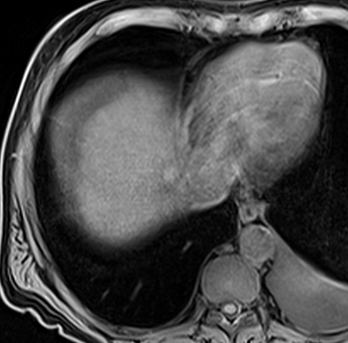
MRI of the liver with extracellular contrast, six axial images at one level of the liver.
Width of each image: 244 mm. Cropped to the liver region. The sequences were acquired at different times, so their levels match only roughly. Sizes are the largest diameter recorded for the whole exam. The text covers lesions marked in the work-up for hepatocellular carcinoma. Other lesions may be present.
(1/6) Fat-suppressed T1 before contrast. A 16 mm segment VIII observation is brighter than the liver on pre-contrast T1.
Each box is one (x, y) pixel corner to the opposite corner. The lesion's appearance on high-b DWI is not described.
The observation lies within (164, 169) to (176, 180).
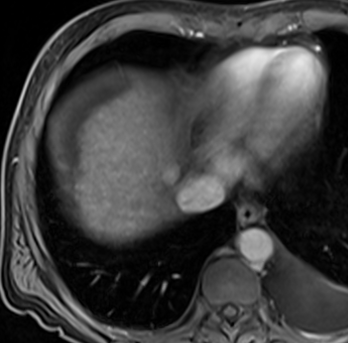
(2/6) T1 fat-sat after contrast, arterial phase. The observation is brighter than the liver in the arterial phase. Bounding box of the observation: (164, 165) to (179, 185).
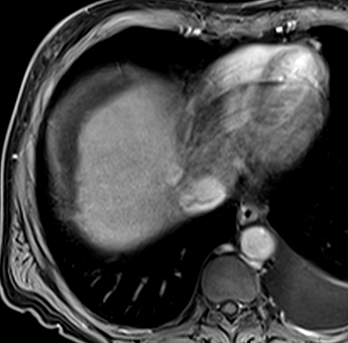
(3/6) Portal venous phase T1 with fat suppression. The observation is brighter than the liver in the portal venous phase. Position of the observation: (166, 166) to (182, 185).
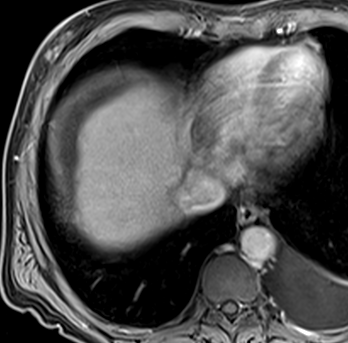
(4/6) Delayed phase T1 with fat suppression. The observation has nearly the same signal as the liver in the delayed phase and has an enhancing capsule. Position of the observation: (166, 166) to (180, 182).
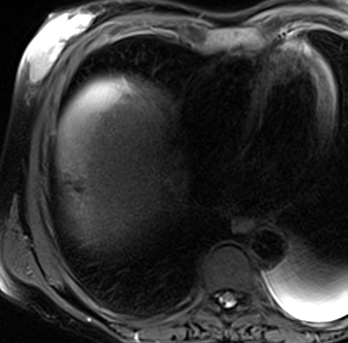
(5/6) T2 with fat suppression. The observation is not visible on T2.
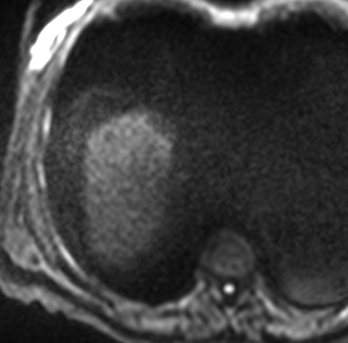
(6/6) DWI at high b-value (b = 800).
Washout was recorded for this lesion and is subtle at most on these images. LI-RADS LR-5. HCC by imaging criteria.